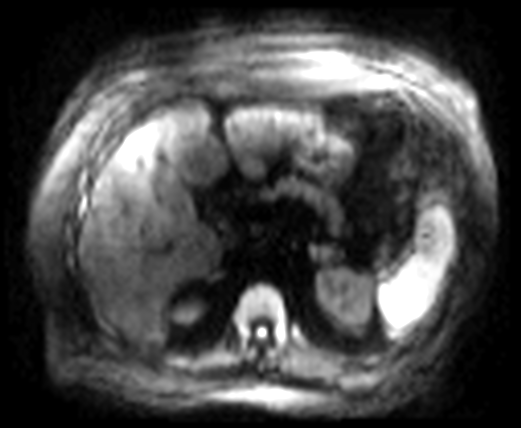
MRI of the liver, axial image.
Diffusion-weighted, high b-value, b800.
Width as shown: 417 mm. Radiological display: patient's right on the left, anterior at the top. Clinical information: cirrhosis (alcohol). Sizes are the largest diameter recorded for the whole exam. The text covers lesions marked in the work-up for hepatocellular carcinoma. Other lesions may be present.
Description: This image shows a 25 mm segment 3 lesion. It has nearly the same signal as the liver on high b-value diffusion. It is cut away from its widest part here.
Summary: On the whole exam it was read as LR-5 (definitely HCC). Diagnosed as hepatocellular carcinoma on imaging.